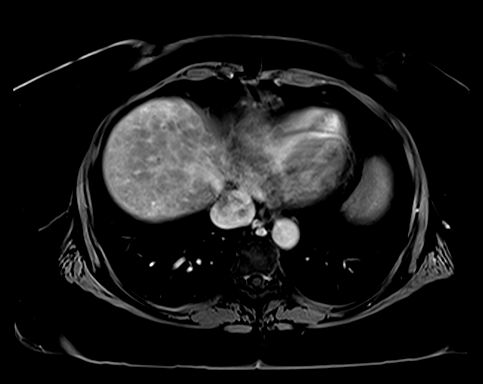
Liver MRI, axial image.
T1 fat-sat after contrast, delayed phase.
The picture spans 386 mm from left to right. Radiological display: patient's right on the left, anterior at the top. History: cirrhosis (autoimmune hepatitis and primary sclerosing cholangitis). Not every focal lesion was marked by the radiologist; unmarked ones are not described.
Summary: This patient had no HCC.